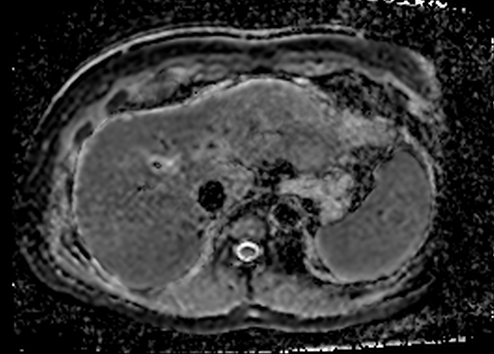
MRI abdomen, liver protocol, axial image.
Apparent diffusion coefficient map.
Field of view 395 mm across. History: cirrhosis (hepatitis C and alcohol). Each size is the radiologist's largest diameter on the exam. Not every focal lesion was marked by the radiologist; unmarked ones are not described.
- Findings: 37 mm lesion in segment II. It is visible on the ADC map.